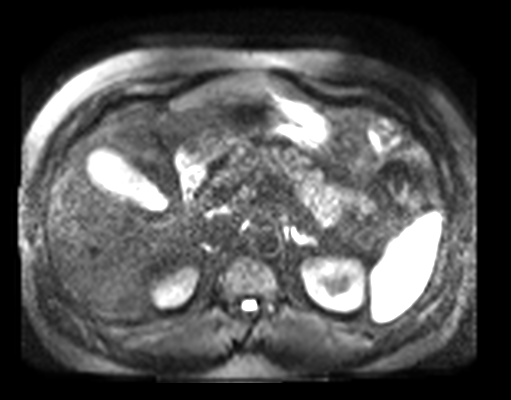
Liver MRI, transverse image.
DWI at high b-value (b = 800).
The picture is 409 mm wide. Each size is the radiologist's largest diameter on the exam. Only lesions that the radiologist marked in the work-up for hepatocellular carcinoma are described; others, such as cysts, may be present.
IMPRESSION: No HCC was found on this exam. No cirrhosis was recorded.